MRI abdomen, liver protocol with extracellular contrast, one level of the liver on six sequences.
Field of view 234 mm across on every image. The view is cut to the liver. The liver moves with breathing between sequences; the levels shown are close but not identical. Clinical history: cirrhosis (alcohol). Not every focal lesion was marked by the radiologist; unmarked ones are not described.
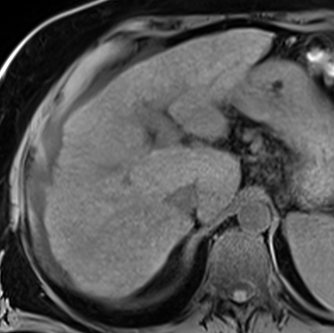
(1/6) Unenhanced T1 fat-sat.
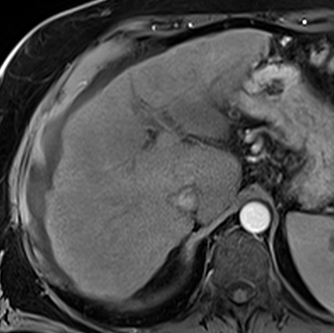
(2/6) Fat-suppressed T1, arterial phase.
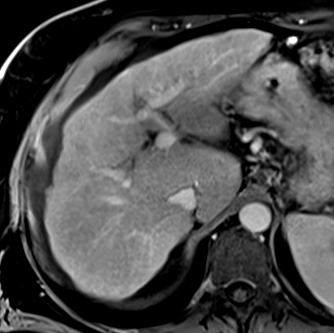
(3/6) T1 fat-sat after contrast, portal venous phase.
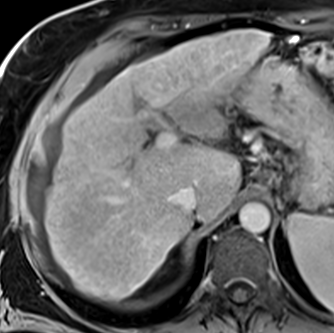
(4/6) Fat-suppressed T1, delayed phase.
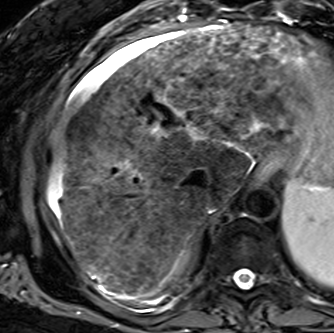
(5/6) Fat-suppressed T2.
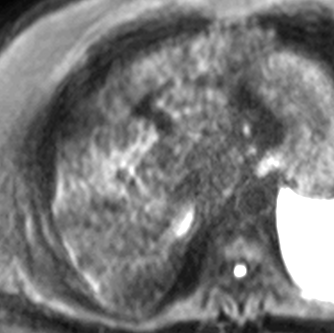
(6/6) Diffusion-weighted, high b-value, b800.
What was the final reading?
This patient had no HCC.